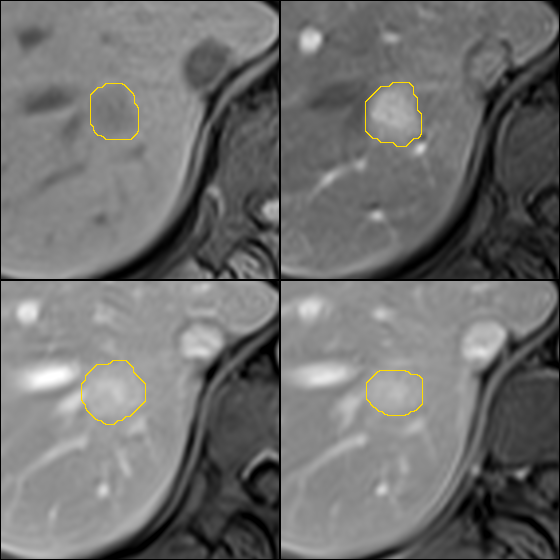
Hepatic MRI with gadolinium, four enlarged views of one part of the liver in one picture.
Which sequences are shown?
Top row, left to right: pre-contrast T1; arterial phase. Bottom row: portal venous phase; delayed phase.
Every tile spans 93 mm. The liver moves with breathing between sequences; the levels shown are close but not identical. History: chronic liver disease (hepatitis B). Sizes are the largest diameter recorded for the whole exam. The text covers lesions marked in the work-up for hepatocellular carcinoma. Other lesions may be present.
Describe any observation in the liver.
There is an observation of 21 mm in segment VII. It is darker than the liver on pre-contrast T1. It enhances more than the liver in the arterial phase. It is brighter than the liver in the portal venous phase and shows no capsule. It is brighter than the liver in the delayed phase. The radiologist also recorded washout, which is hard to see on these views.
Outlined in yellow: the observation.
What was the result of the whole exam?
Observation of 21 mm in segment VII. Major features: arterial phase hyperenhancement and washout. LR-5 (definitely HCC). Biopsy: well differentiated hepatocellular carcinoma.